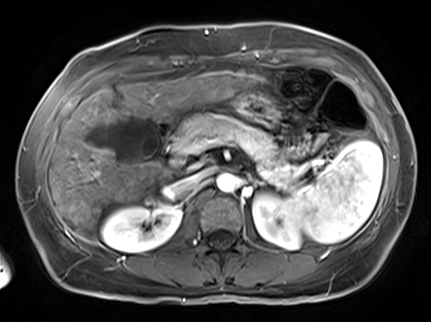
MRI of the liver, axial slice.
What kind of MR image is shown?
Arterial phase T1 with fat suppression.
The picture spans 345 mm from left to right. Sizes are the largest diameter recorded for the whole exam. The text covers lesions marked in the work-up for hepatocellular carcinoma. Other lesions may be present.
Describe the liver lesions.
There is a 16 mm segment 5 nodule. It is brighter than the liver in the arterial phase. This slice passes off its center.
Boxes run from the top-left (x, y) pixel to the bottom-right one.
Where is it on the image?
Bounding box of the nodule: (84, 166) to (96, 178).
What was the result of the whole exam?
Reading of the full exam: LI-RADS LR-3. Recorded as a presumed dysplastic nodule; not diagnosed as HCC.